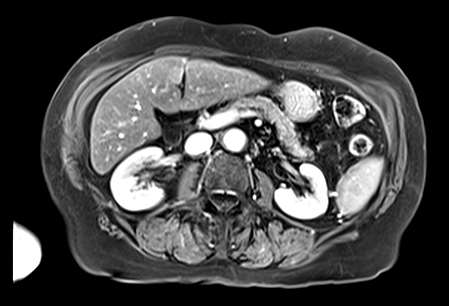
Hepatic MRI, axial slice.
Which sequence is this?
Fat-suppressed T1, delayed phase.
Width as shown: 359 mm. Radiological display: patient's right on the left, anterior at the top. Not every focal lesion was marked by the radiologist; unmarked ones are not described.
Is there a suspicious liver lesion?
A lesion of 14 mm in segment 4 is seen. It is brighter than the liver in the delayed phase. An enhancing capsule in the delayed phase was recorded for this lesion. Washout in the delayed phase was recorded for this lesion but is not obvious on this image.
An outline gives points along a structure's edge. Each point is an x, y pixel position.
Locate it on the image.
Outline of the lesion: 175,68 181,69 180,81 175,81 170,76 170,71.
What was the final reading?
On the whole exam it was read as LI-RADS category LR-5 (definitely HCC). Biopsy showed well differentiated hepatocellular carcinoma.